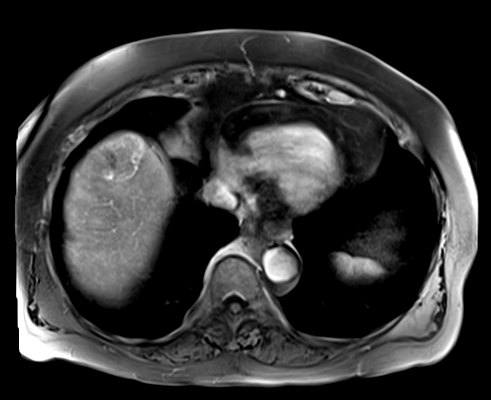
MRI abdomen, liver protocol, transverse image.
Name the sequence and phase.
Fat-suppressed T1, portal venous phase.
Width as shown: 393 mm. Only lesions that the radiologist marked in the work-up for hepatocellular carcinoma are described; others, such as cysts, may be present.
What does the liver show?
5.7 cm segment 8 lesion. It is partly darker than the liver in the portal venous phase (subtle washout) and is bordered by an enhancing capsule.
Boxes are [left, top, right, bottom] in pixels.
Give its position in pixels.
Bounding box of the lesion: [83, 135, 143, 181].